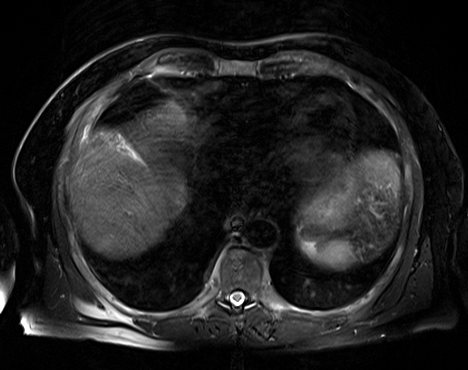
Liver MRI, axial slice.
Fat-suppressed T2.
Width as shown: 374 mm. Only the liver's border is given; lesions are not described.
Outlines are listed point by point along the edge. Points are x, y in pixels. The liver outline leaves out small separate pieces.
Liver outline: 168,105 173,105 177,108 184,119 186,127 186,144 181,166 184,189 183,201 168,222 159,243 152,250 135,252 127,255 124,253 114,253 101,249 88,241 82,235 72,212 72,185 79,168 90,153 96,148 103,146 110,146 129,160 147,166 148,164 146,160 137,152 131,141 124,133 124,129.